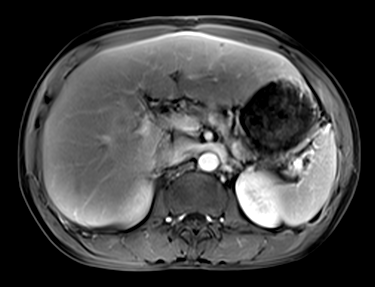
Liver MRI, axial slice.
Fat-suppressed T1, delayed phase.
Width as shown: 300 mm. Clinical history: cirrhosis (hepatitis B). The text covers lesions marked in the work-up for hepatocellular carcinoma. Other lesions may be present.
Reading: 14 mm observation in segment 5. It is darker than the liver in the delayed phase (washout). It is cut away from its widest part here.
Summary: With all sequences, the radiologist's category is LR-5 (definitely HCC). Diagnosed as hepatocellular carcinoma on imaging.